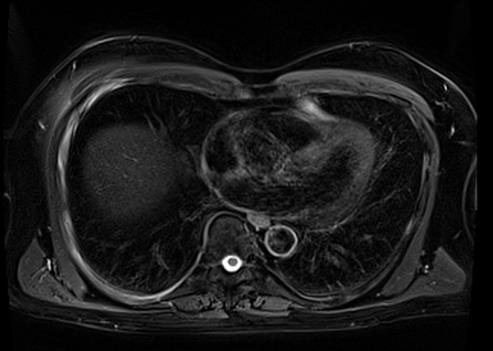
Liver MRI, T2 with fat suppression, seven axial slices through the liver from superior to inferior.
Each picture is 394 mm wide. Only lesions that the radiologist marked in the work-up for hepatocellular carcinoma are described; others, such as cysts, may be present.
(1/7)
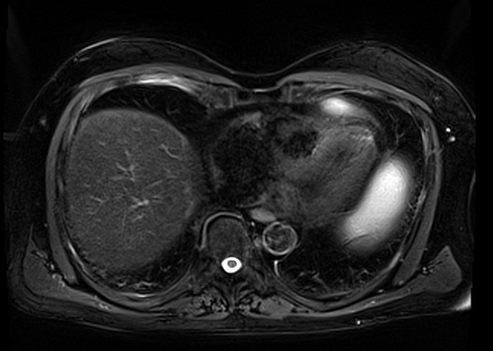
(2/7)
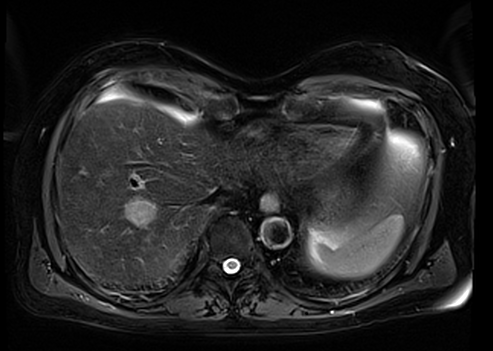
(3/7) A 30 mm segment 7 mass is brighter than the liver on T2.
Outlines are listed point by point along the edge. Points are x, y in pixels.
Outline of the mass: 136,195 153,201 158,208 156,217 146,227 136,226 124,217 124,204.
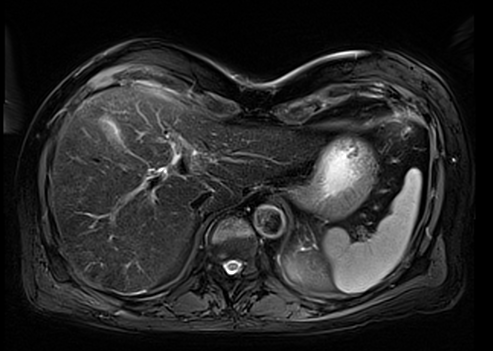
(4/7)
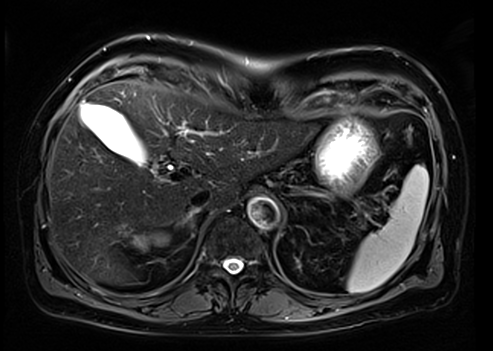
(5/7)
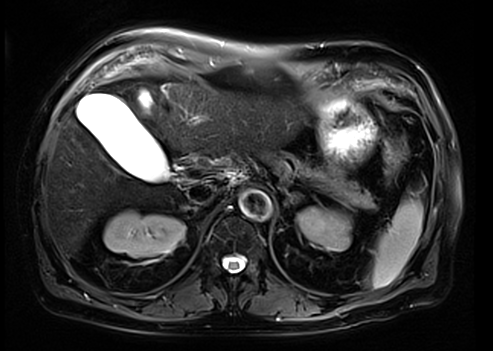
(6/7)
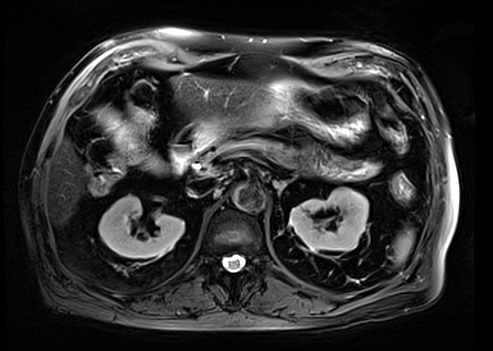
(7/7)
One lesion marked on this exam: 30 mm segment 7 mass, LR-5, biopsy-proven HCC. Single tumor, early stage by the Barcelona criteria. Background: cirrhosis. The radiologist recorded no cirrhotic distortion.